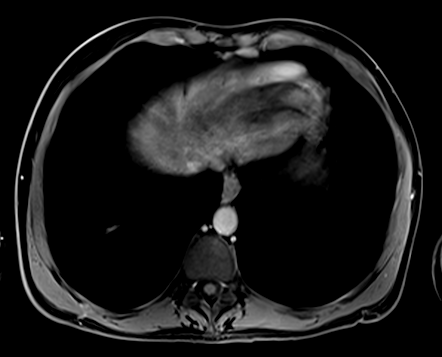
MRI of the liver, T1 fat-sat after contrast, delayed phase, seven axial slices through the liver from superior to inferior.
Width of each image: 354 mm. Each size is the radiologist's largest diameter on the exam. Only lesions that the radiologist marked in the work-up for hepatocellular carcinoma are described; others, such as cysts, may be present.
Image 1 of 7
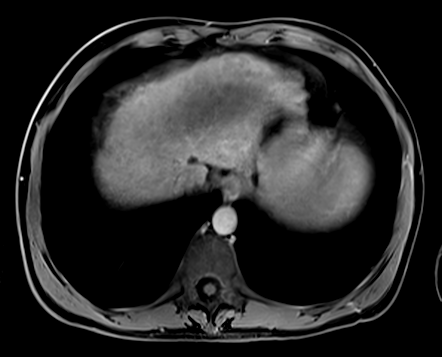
Image 2 of 7
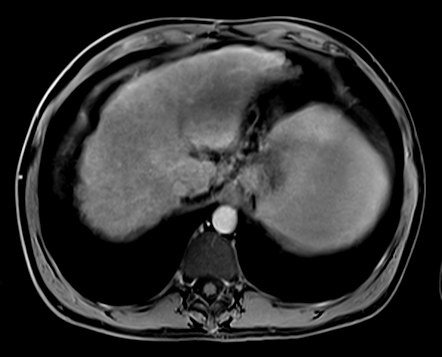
Image 3 of 7
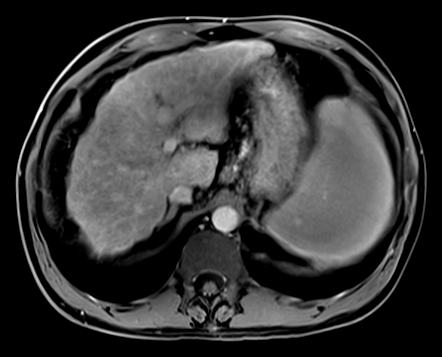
Image 4 of 7
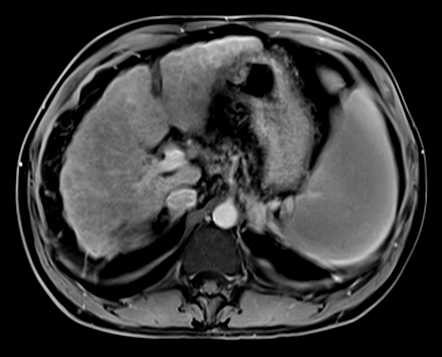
Image 5 of 7
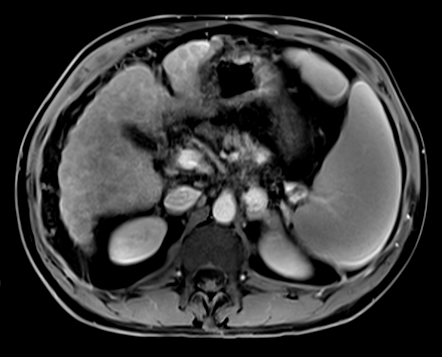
Image 6 of 7
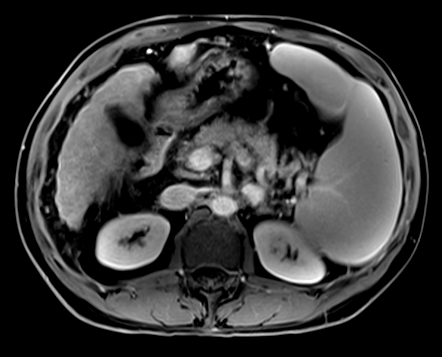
Image 7 of 7
Summary: This patient had no HCC. Known cirrhosis.